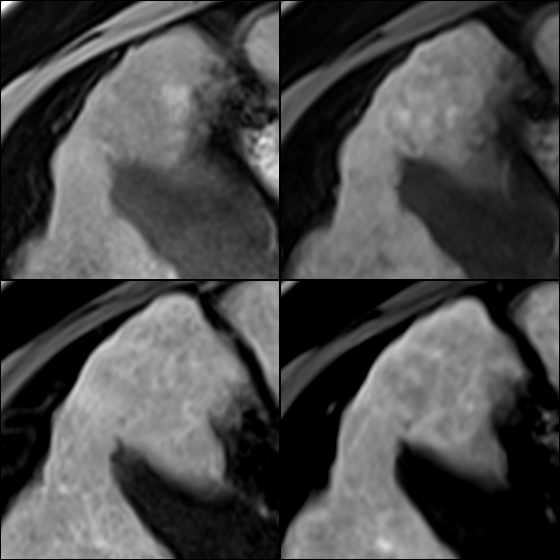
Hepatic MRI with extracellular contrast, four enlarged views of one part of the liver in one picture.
Tiles from left to right. Upper row: pre-contrast T1; arterial phase. Lower row: portal venous phase; delayed phase.
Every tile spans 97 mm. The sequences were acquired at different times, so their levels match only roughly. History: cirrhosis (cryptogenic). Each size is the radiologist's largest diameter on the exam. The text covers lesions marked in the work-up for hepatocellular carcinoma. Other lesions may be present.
A lesion of 4.5 cm in segment 4 is seen. It is hyperintense in the arterial phase. It is about isointense to the liver in the portal venous phase. It shows subtle washout in the delayed phase. It is not visible on pre-contrast T1. LI-RADS LR-5. HCC by imaging criteria.